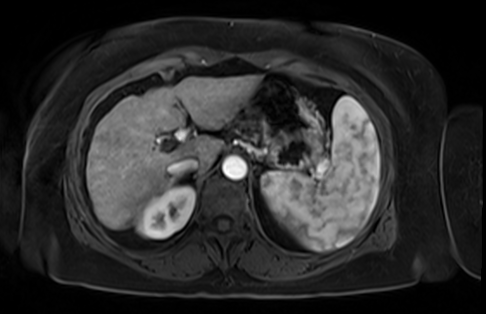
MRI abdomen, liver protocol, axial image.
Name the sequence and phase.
T1 fat-sat after contrast, arterial phase.
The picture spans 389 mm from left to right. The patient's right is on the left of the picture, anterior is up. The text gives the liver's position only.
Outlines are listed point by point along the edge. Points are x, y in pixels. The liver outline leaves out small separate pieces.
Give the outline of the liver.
The liver's border passes through 250,77 259,78 250,90 244,102 224,122 204,124 199,122 190,110 184,109 182,112 183,116 180,127 160,129 157,132 154,149 157,153 162,155 167,155 199,138 207,138 220,142 222,146 215,153 209,166 202,171 202,163 195,153 183,154 169,161 162,170 162,177 165,183 160,188 149,194 125,223 117,227 107,225 97,211 90,186 90,152 97,129 105,118 131,97 143,98 160,89 169,89 172,91 189,78 204,80 240,80.